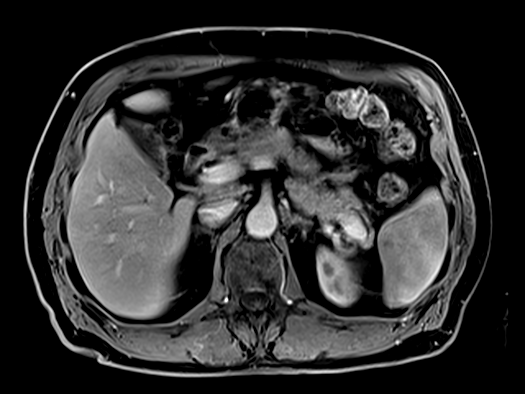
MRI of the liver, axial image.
Portal venous phase T1 with fat suppression.
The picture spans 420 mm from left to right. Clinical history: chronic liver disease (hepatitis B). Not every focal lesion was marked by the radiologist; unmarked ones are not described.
IMPRESSION: No HCC was found on this exam.